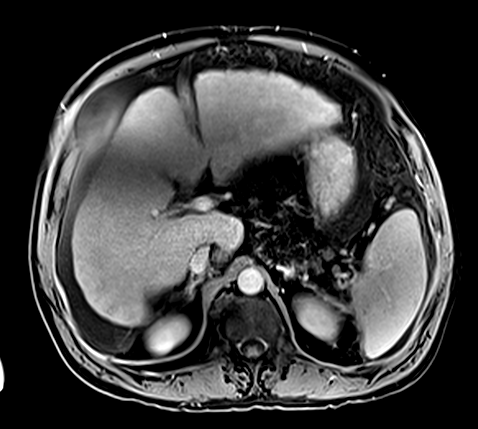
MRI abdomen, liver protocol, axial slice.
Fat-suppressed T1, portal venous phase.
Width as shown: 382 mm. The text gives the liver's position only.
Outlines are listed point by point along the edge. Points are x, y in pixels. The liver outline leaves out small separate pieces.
The liver's border passes through 219,74 260,74 293,84 330,105 334,112 333,117 326,124 297,136 288,147 270,152 265,150 248,157 225,177 220,178 215,174 214,154 203,160 194,178 184,180 178,175 168,175 168,195 152,209 155,220 183,222 225,217 236,223 240,236 226,250 220,250 220,243 214,237 197,243 185,260 185,274 174,282 145,290 142,294 144,314 137,319 123,319 99,308 87,292 77,261 77,221 122,127 138,102 158,89 168,91 178,114 193,137 203,143 205,133 200,111 200,82 206,77.